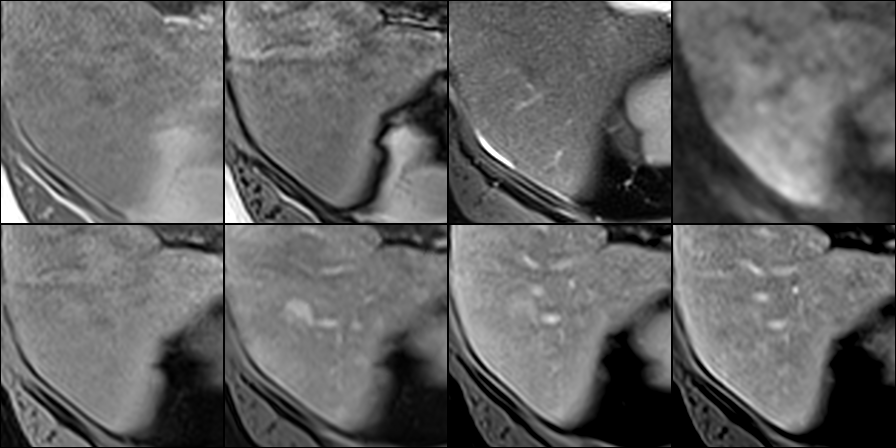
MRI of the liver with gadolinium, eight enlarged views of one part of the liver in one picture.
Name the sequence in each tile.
Top row, left to right: in-phase T1; opposed-phase T1; fat-suppressed T2; high-b DWI. Bottom row: pre-contrast T1; arterial phase; portal venous phase; delayed phase.
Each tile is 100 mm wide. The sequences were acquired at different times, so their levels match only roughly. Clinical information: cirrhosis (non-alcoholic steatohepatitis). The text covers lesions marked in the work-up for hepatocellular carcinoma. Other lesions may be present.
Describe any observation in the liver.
A 21 mm nodule in segment VI is seen. It has nearly the same signal as the liver on pre-contrast T1. It is hyperenhancing in the arterial phase. It does not wash out in the portal venous phase and shows no capsule. It has no correlate on T2, on high b-value diffusion or in the delayed phase.
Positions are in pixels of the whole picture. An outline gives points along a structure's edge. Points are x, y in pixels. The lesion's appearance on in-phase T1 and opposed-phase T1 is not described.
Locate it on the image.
Outline of the nodule on the portal venous phase tile: 516,298 531,299 536,321 534,328 522,329 516,326 509,316 509,308.
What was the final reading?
21 mm nodule in segment VI. LR-3, intermediate probability of malignancy. The major features alone would give LR-4; the radiologist chose one step lower. The radiologist's working diagnosis was a dysplastic nodule.